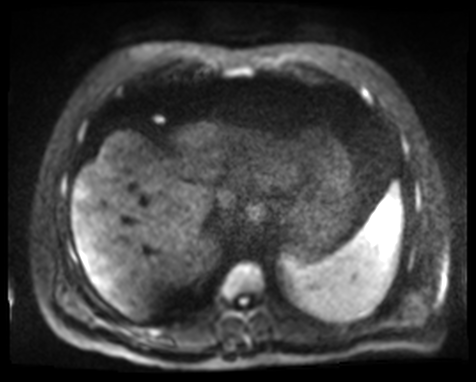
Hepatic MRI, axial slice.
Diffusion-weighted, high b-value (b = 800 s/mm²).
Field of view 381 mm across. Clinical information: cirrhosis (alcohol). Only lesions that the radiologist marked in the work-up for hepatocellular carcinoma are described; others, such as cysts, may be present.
- Findings: This image shows a lesion of 15 mm in segment VIII. It is brighter than the liver on high b-value diffusion.
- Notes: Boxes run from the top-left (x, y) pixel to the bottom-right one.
- Position: The lesion lies within (74, 183) to (90, 198).
- Impression: Reading of the full exam: LR-5, definitely HCC. HCC by imaging criteria.